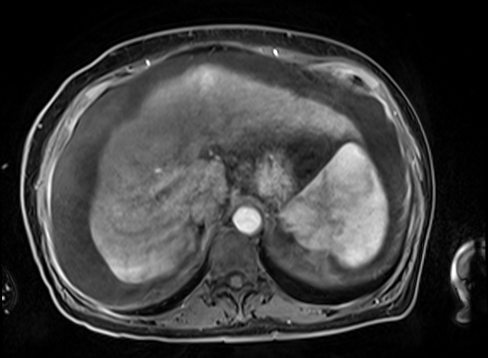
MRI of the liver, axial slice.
Arterial phase T1 with fat suppression.
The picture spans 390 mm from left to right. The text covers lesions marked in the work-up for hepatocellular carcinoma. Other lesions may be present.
Reading: 15 mm segment VI observation. It shows arterial phase hyperenhancement. It is cut away from its widest part here. 18 mm observation in segment III. It is hyperenhancing in the arterial phase. It is cut away from its widest part here.